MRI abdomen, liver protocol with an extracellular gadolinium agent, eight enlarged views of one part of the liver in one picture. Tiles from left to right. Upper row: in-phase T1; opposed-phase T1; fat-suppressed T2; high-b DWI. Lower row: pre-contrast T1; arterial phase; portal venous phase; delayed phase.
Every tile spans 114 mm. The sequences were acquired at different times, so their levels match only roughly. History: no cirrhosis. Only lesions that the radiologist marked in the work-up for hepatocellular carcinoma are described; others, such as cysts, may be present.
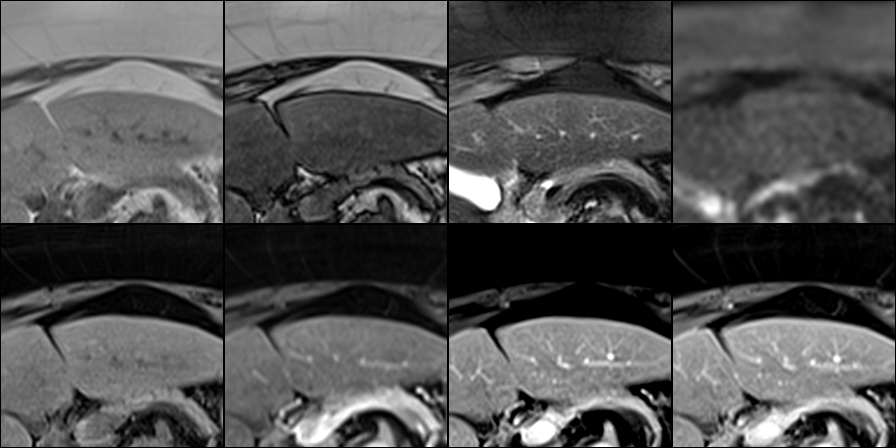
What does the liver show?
This patient had no HCC.